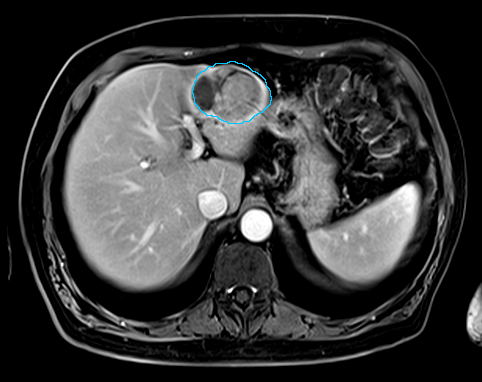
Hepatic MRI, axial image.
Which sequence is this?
Fat-suppressed T1, portal venous phase.
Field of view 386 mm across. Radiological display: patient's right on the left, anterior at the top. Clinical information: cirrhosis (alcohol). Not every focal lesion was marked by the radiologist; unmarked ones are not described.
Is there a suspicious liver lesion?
There is a lesion of 62 mm in segments II and III. It washes out in the portal venous phase. An enhancing capsule in the portal venous phase was recorded for this lesion.
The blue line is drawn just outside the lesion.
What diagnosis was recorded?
Reading of the full exam: LR-5 (definitely HCC). Diagnosed as hepatocellular carcinoma on imaging.